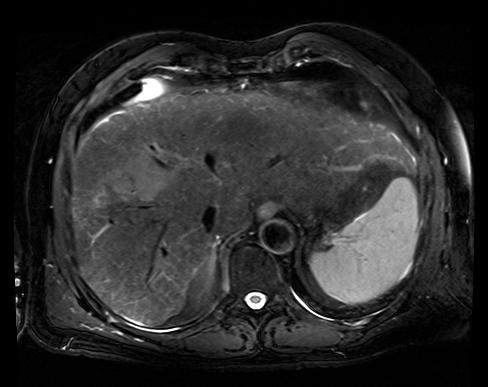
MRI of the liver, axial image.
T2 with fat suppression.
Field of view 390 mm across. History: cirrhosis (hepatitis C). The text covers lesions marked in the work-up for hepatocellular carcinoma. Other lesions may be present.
There is a 70 mm segment 8 lesion. It is mildly hyperintense on T2. This slice passes off its center.
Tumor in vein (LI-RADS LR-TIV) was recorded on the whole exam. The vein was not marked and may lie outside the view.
Recorded diagnosis: HCC.